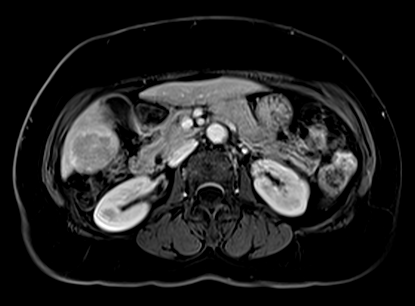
MRI of the liver, axial image.
Delayed phase T1 with fat suppression.
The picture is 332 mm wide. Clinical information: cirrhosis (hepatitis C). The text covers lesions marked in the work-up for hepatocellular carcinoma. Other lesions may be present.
4.7 cm segment 5 observation. It is partly darker than the liver in the delayed phase (subtle washout) and has an enhancing capsule.